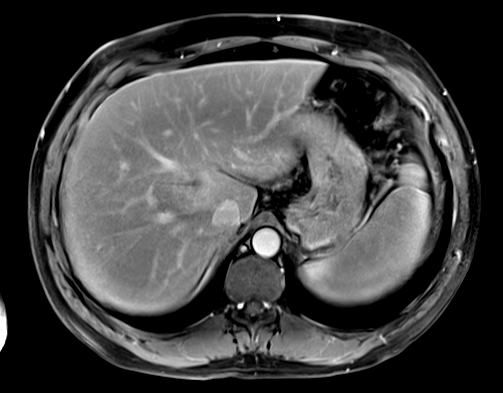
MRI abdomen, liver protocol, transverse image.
Delayed phase T1 with fat suppression.
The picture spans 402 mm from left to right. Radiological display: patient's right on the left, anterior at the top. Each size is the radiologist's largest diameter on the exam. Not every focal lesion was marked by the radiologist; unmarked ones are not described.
A mass of 7.0 cm in segment 1 is seen. It has nearly the same signal as the liver in the delayed phase. This slice passes off its center. The radiologist also recorded an enhancing capsule in the delayed phase. Washout in the delayed phase was recorded for this lesion and is subtle at most on this image.
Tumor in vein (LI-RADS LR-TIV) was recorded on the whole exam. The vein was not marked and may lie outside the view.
Recorded as hepatocellular carcinoma.